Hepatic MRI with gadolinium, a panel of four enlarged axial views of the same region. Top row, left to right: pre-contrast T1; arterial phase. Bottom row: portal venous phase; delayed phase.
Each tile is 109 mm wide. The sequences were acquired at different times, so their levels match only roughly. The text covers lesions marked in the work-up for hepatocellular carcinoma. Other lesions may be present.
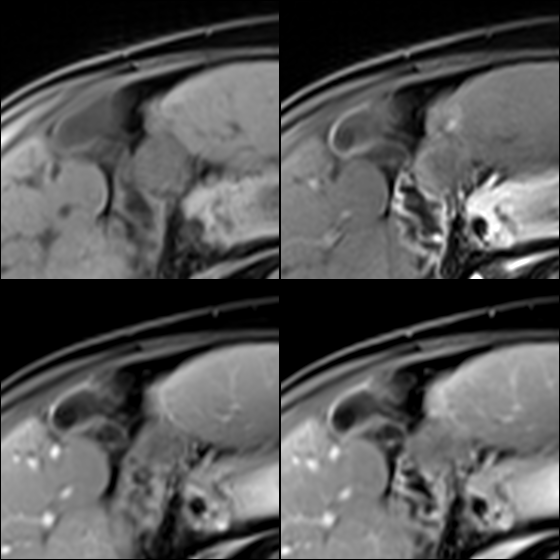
This image shows a 12 mm observation in segment III. It has low signal on pre-contrast T1. It shows arterial phase hyperenhancement. It cannot be told from the liver in the portal venous phase or in the delayed phase.
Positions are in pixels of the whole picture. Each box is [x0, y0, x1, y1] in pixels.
Position of the 12 mm observation in segment III on the arterial phase tile: [443, 104, 461, 128]. On the pre-contrast T1 tile, the 12 mm observation in segment III lies within [163, 103, 180, 126]. Major LI-RADS features recorded: arterial phase hyperenhancement. LR-4, probably HCC. The major features alone give LR-3; ancillary features allow a step up to LR-4. The radiologist's working diagnosis was a dysplastic nodule. Also in view: a 26 mm observation in segment III (LR-5, biopsy-proven HCC).